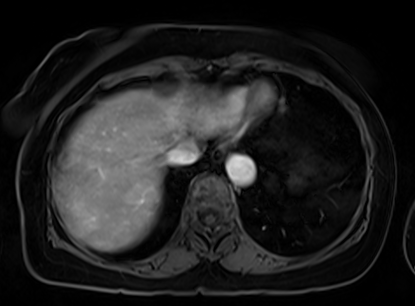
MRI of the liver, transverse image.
T1 fat-sat after contrast, arterial phase.
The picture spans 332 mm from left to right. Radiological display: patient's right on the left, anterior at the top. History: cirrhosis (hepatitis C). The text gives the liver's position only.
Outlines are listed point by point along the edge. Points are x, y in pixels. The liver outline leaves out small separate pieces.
The outline of the liver runs through 171,84 215,87 231,102 238,113 237,116 222,132 202,144 195,141 189,141 169,148 164,153 160,163 162,174 160,178 159,202 155,220 149,231 132,246 117,250 97,249 73,229 61,212 60,205 56,197 56,174 60,162 62,147 81,118 100,102 123,91.